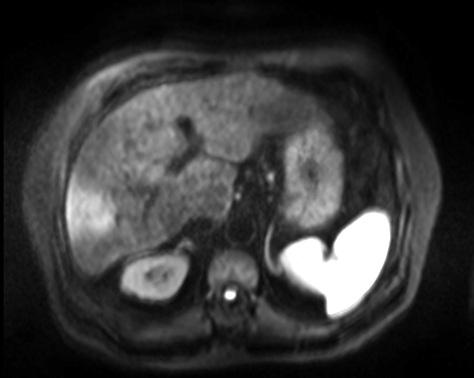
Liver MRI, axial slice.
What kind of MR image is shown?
DWI at high b-value (b = 600).
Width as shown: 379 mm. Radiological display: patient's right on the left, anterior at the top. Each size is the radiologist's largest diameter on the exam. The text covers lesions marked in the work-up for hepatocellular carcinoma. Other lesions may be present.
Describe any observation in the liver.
This image shows a 63 mm mass in segments 5, 6, 7 and 8. It is brighter than the liver on high b-value diffusion.
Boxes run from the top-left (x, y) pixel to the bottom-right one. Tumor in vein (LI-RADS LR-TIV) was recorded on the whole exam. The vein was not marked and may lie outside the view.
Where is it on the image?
Position of the mass: (68, 176) to (117, 240).
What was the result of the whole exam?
Biopsy showed hepatocellular carcinoma.